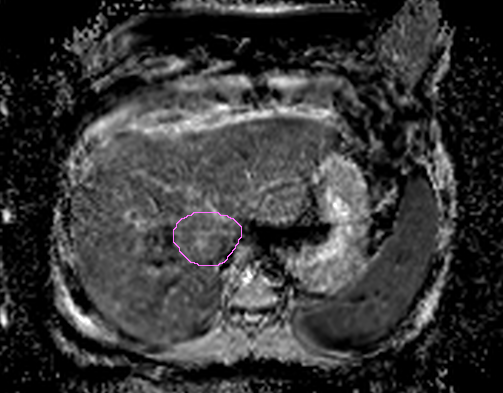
MRI of the liver, transverse image.
ADC map.
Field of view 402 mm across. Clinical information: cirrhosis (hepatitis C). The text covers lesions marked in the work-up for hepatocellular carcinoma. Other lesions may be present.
A 70 mm lesion in segment I is seen. It is visible on the ADC map. It is cut away from its widest part here.
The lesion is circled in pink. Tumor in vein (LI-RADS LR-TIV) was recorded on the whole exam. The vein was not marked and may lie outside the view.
Recorded as hepatocellular carcinoma.